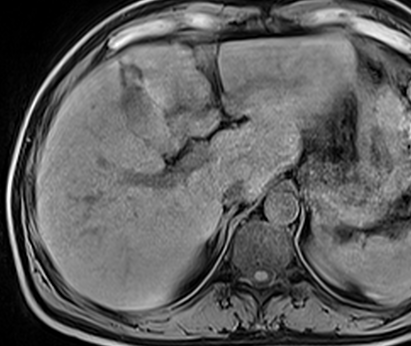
Liver MRI with gadolinium, six matched axial images.
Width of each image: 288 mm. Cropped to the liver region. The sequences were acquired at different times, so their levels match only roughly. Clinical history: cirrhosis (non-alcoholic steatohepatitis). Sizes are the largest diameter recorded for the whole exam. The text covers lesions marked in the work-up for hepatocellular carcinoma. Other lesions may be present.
(1/6) Pre-contrast T1 with fat suppression.
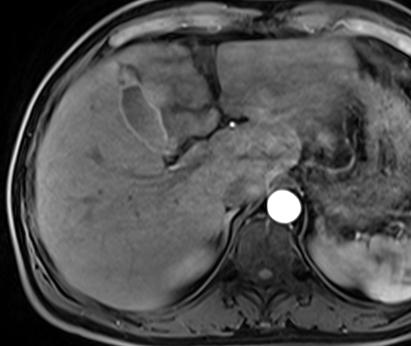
(2/6) First of three arterial acquisitions.
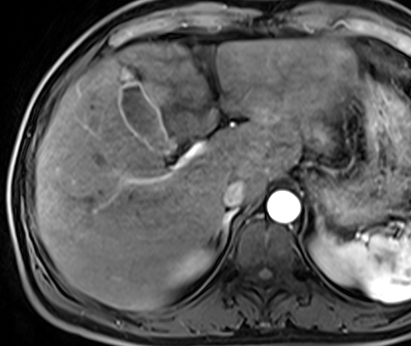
(3/6) Second of three arterial acquisitions.
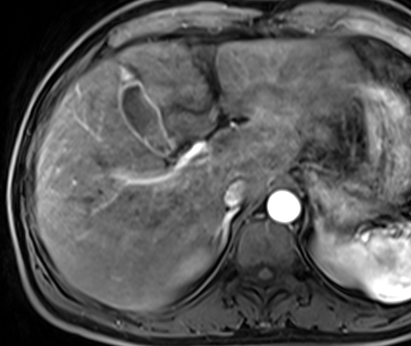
(4/6) Arterial phase, third of three in one breath-hold.
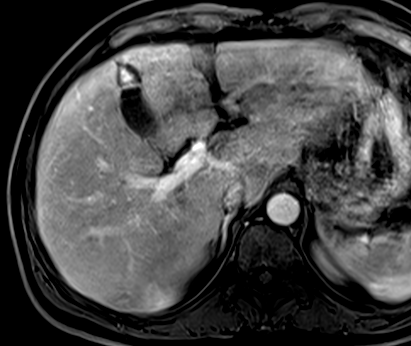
(5/6) Portal venous phase T1 with fat suppression.
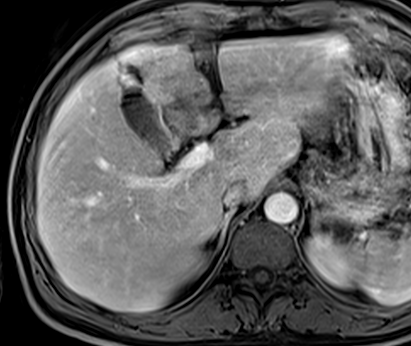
(6/6) Delayed phase T1 with fat suppression.
- Impression: This patient had no HCC.